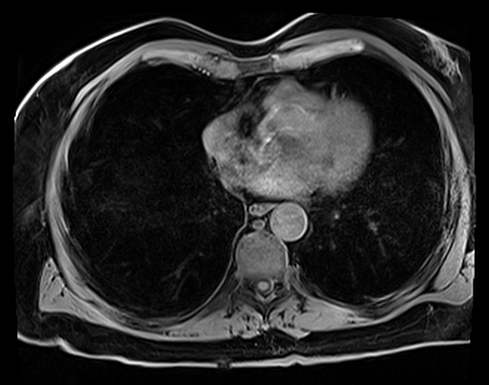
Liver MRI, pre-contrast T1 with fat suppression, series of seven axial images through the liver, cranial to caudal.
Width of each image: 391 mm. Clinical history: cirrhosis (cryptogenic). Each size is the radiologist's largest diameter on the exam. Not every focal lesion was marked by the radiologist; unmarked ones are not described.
Image 1 of 7
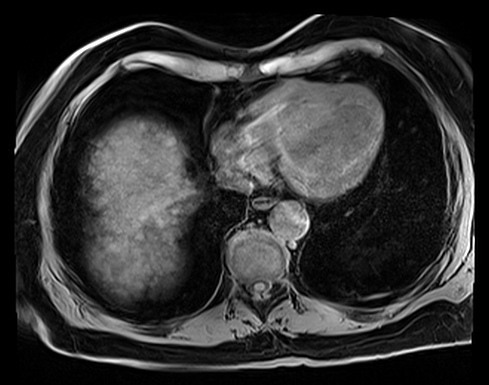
Image 2 of 7
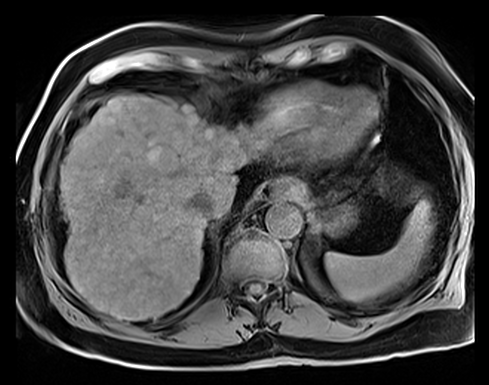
Image 3 of 7: A lesion of 31 mm in segment 4 has nearly the same signal as the liver on pre-contrast T1.
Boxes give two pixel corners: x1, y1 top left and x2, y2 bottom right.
Bounding box of the 31 mm lesion in segment 4: x1=148 y1=144 x2=180 y2=172.
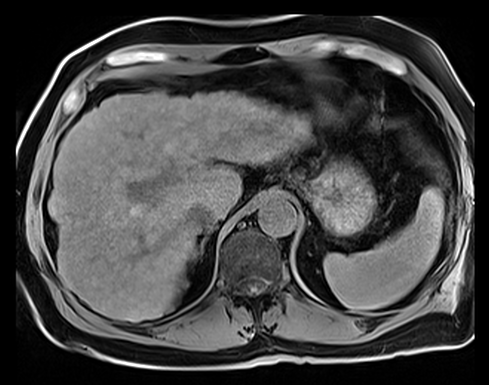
Image 4 of 7
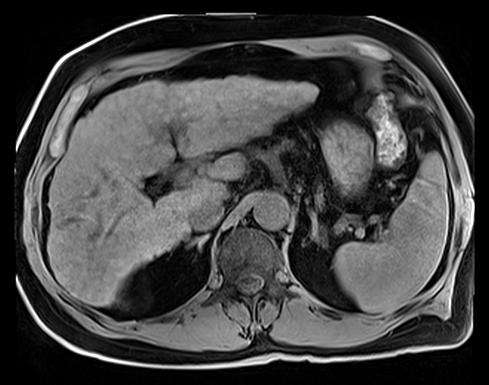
Image 5 of 7
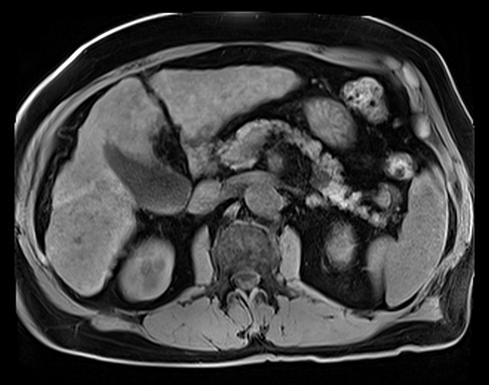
Image 6 of 7
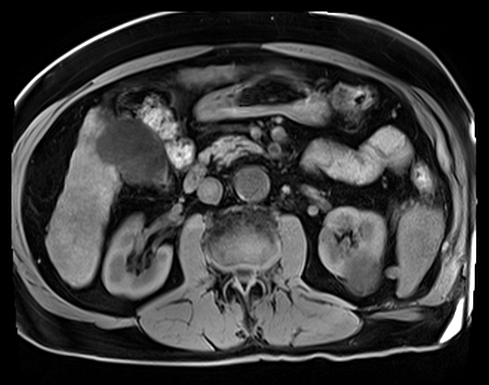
Image 7 of 7
Description: The lesion of 45 mm in segment 4 cannot be told from the liver on pre-contrast T1. The 10 mm segment 2 lesion has no correlate on pre-contrast T1.
IMPRESSION: Three lesions marked on this exam: 31 mm segment 4 lesion, LR-5, HCC by imaging; 10 mm segment 2 lesion, LR-3, presumed dysplastic nodule; 45 mm segment 4 lesion, LR-5, HCC by imaging. Multiple tumors, beyond early stage by the Barcelona criteria. Background liver as recorded for the exam: moderate cirrhotic distortion, a nodular contour and varices as a sign of portal hypertension.